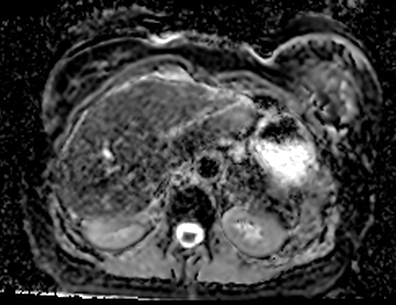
MRI of the liver, transverse image.
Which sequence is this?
Apparent diffusion coefficient map.
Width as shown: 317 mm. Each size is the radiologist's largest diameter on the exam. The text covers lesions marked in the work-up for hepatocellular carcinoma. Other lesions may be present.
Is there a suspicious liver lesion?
32 mm observation in the liver. It is bright on the ADC map. It is cut away from its widest part here.
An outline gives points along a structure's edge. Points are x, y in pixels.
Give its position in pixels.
Outline of the observation: (234, 106) (249, 106) (253, 110) (253, 117) (251, 121) (243, 126) (229, 126) (224, 121) (224, 115) (228, 109).
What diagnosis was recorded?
Reading of the full exam: LR-5, definitely HCC. Biopsy showed moderately differentiated hepatocellular carcinoma.